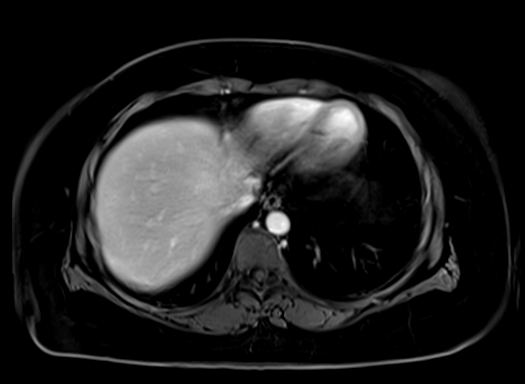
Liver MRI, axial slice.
Portal venous phase T1 with fat suppression.
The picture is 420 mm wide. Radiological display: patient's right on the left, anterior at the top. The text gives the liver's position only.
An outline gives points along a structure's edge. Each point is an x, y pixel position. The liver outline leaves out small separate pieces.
The outline of the liver runs through (154, 120) (217, 121) (220, 123) (233, 123) (257, 160) (258, 176) (260, 178) (260, 192) (252, 203) (227, 222) (212, 255) (197, 270) (191, 271) (182, 280) (178, 281) (161, 293) (141, 294) (128, 288) (118, 279) (113, 271) (110, 261) (97, 240) (94, 224) (94, 189) (98, 173) (102, 169) (103, 163) (112, 146) (130, 131) (136, 128) (141, 128).